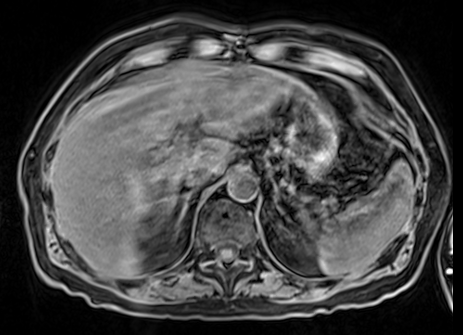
MRI abdomen, liver protocol, axial slice.
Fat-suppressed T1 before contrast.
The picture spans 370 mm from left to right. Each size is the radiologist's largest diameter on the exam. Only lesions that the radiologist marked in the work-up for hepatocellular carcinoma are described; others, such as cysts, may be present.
- Findings: A nodule in segments 2 and 4 is seen. It is visible on pre-contrast T1. This slice passes off its center.
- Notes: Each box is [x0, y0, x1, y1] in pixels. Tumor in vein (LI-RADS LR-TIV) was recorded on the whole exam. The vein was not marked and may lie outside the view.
- Position: The nodule lies within [188, 118, 219, 151].
- Impression: Biopsy: well differentiated hepatocellular carcinoma.